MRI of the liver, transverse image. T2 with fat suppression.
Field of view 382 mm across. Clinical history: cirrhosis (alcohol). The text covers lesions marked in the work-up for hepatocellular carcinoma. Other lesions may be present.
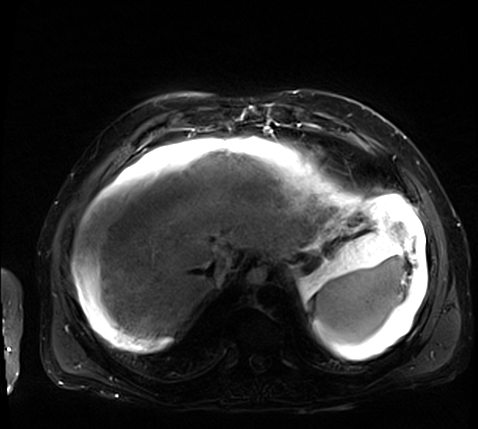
- Findings: A 15 mm segment 7 observation is seen. It is about isointense to the liver on T2.
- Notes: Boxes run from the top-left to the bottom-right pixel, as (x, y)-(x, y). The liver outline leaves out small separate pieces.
- Position: Bounding box of the observation: (156, 272)-(167, 285).
Bounding box of the liver: (104, 158)-(286, 327).